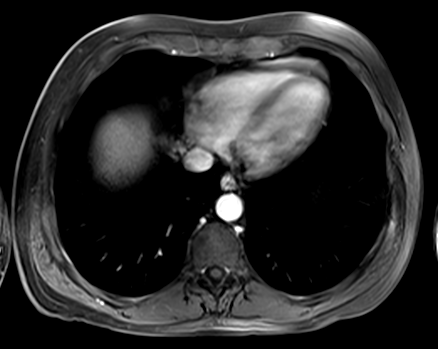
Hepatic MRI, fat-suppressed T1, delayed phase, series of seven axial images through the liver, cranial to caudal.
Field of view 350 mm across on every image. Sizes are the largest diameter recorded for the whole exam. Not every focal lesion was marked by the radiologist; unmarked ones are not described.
Image 1 of 7
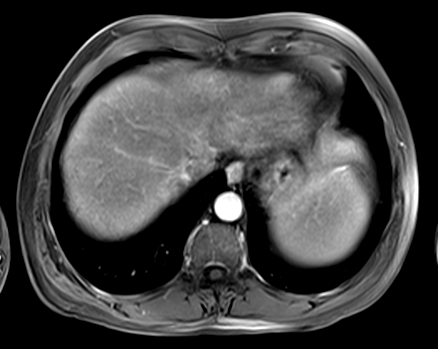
Image 2 of 7: A mass of 32 mm in segment VII shows washout in the delayed phase and has an enhancing capsule.
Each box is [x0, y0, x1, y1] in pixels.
Position of the mass: [163, 178, 187, 197].
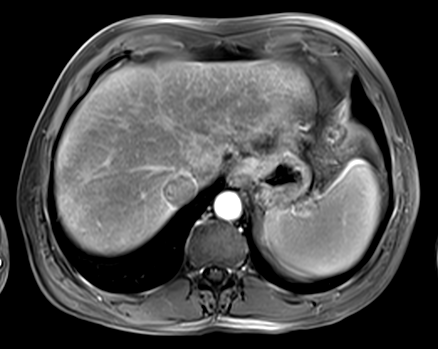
Image 3 of 7: The mass is seen again. Bounding box of the mass: [163, 173, 197, 209].
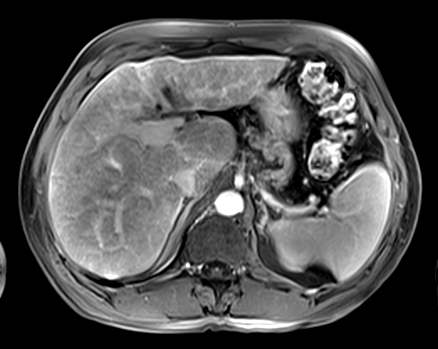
Image 4 of 7
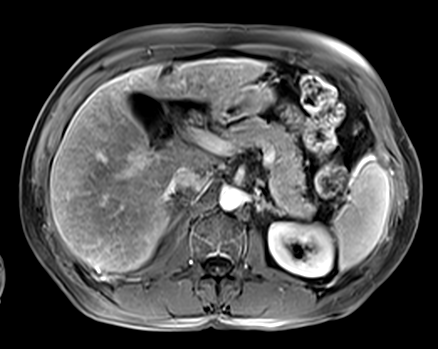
Image 5 of 7
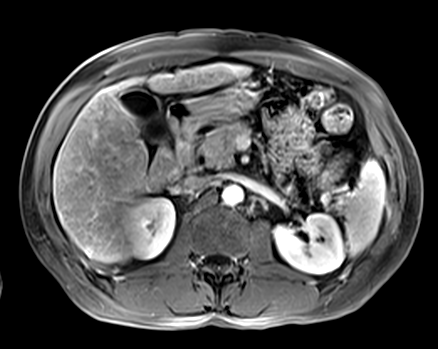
Image 6 of 7
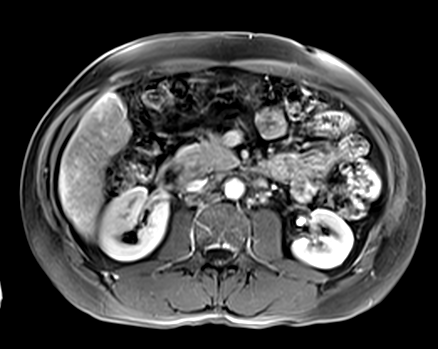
Image 7 of 7
Impression: One lesion marked on this exam: mass of 32 mm in segment VII, LR-5, biopsy-proven HCC. Recorded pattern: single tumor; Barcelona criteria: early stage. Known cirrhosis. The radiologist recorded moderate cirrhotic distortion.